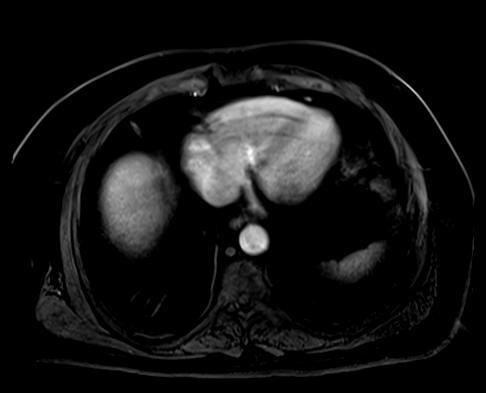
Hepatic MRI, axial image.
T1 fat-sat after contrast, portal venous phase.
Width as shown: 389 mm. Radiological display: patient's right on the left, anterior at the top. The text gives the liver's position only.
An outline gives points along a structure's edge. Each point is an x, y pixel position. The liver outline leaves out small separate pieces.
The outline of the liver runs through (132, 156) (147, 157) (160, 167) (163, 175) (163, 185) (168, 195) (168, 225) (165, 233) (157, 244) (148, 251) (133, 251) (122, 244) (111, 232) (103, 208) (105, 186) (109, 174) (119, 163).